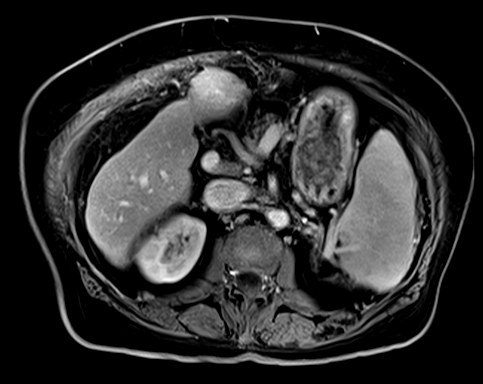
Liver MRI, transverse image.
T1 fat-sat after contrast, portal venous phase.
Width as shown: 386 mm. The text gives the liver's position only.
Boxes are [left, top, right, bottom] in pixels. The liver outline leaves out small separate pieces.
Bounding box of the liver: [90, 71, 239, 263].